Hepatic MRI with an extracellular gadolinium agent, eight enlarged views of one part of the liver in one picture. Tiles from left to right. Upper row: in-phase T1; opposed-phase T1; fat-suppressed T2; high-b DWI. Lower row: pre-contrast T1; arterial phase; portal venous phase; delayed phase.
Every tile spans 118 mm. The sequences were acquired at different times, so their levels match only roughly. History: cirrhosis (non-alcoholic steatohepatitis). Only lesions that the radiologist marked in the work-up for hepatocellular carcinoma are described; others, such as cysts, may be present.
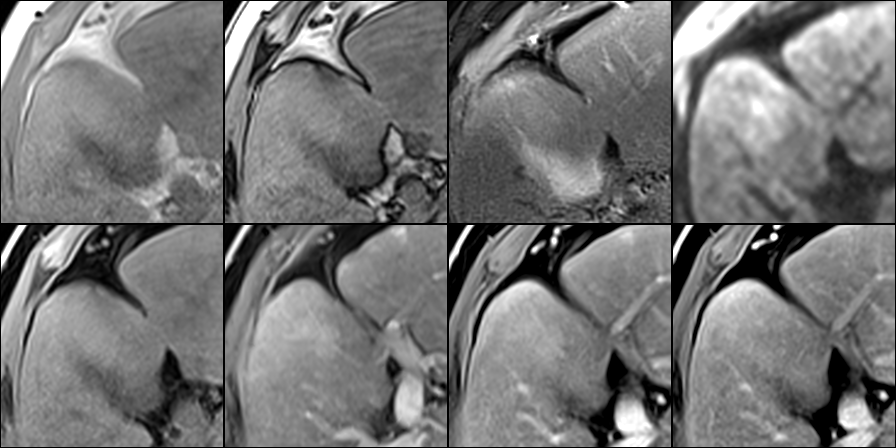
Findings: There is a 32 mm segment 4 observation. It is slightly brighter than the liver on T2. It is mildly hyperintense on high b-value diffusion. It is visible on pre-contrast T1. It is brighter than the liver in the arterial phase. It remains hyperintense to the liver in the portal venous phase without washout. It is partly darker than the liver in the delayed phase (subtle washout). An enhancing capsule in the delayed phase was recorded for this lesion.
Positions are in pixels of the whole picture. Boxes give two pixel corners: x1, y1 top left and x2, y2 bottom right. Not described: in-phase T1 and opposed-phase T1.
Position of the observation on the fat-suppressed T2 tile: x1=522 y1=91 x2=568 y2=139.
IMPRESSION: Observation of 32 mm in segment 4. Major LI-RADS features recorded: arterial phase hyperenhancement, washout and an enhancing capsule. LR-5 (definitely HCC). Diagnosed as hepatocellular carcinoma on imaging.